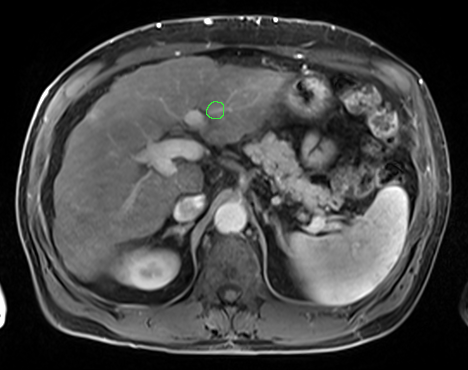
Hepatic MRI, transverse image.
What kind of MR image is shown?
Fat-suppressed T1, arterial phase.
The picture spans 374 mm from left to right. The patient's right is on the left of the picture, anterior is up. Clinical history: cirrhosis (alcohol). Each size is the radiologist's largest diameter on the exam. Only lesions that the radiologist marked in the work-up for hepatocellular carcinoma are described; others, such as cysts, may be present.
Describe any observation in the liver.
There is a 1.6 cm observation in segment III. It shows arterial phase hyperenhancement. This slice passes off its center.
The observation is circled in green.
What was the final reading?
Reading of the full exam: LR-4 (probably HCC). Biopsy showed moderately differentiated hepatocellular carcinoma.